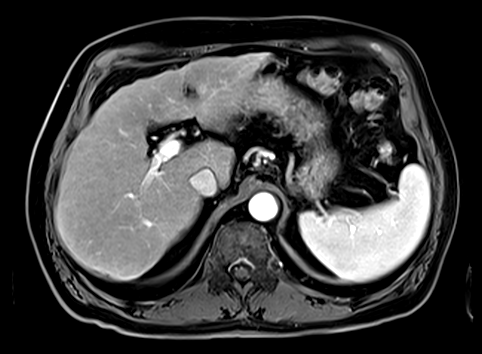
Liver MRI, axial image.
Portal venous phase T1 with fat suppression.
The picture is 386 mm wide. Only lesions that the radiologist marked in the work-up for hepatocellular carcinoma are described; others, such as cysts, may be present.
Findings: This image shows a 10 mm observation in segment III. It is brighter than the liver in the portal venous phase. This slice passes off its center. An enhancing capsule in the portal venous phase was recorded for this lesion. Washout in the portal venous phase was recorded for this lesion but is not obvious on this image.
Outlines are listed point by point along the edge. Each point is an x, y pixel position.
Outline of the observation: 199,86 204,86 205,91 200,92.
Impression: Reading of the full exam: LR-5 (definitely HCC). HCC by imaging criteria.